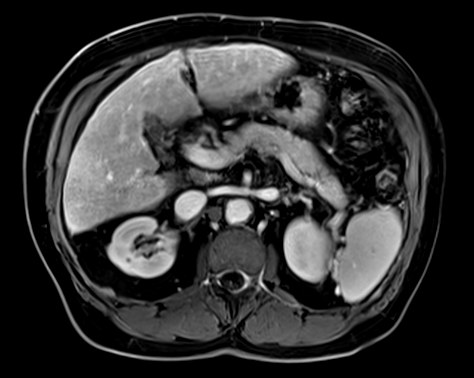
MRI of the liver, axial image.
Fat-suppressed T1, delayed phase.
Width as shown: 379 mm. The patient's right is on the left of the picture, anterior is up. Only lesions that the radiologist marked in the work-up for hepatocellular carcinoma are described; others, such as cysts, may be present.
Findings: A lesion of 63 mm in segments 5, 6, 7 and 8 is seen. It stays brighter than the liver in the delayed phase (no washout) and has no enhancing capsule. This slice passes off its center.
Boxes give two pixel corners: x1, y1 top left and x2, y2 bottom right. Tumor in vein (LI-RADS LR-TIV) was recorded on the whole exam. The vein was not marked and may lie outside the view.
Position of the lesion: x1=65 y1=153 x2=107 y2=193.
Summary: Tissue diagnosis: HCC.